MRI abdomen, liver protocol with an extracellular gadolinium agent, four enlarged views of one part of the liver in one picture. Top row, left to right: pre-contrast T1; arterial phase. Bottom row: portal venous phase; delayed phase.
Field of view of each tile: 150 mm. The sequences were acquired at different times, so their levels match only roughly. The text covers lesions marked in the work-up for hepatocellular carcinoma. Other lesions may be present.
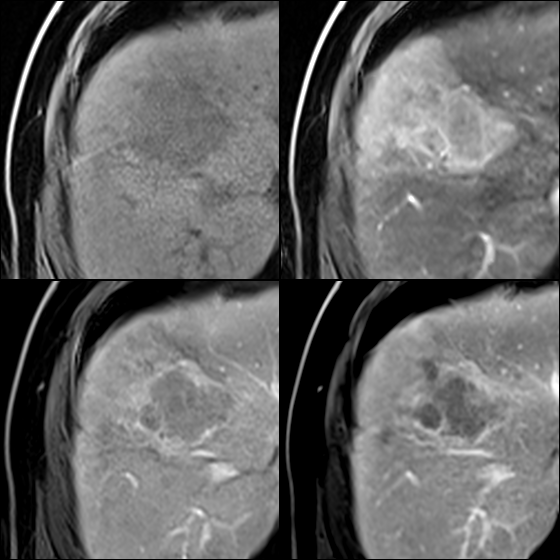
FINDINGS: A 70 mm lesion in segment 8 is seen. It has low signal on pre-contrast T1. It is hyperenhancing in the arterial phase. It washes out in the portal venous phase and has an enhancing capsule. It shows washout in the delayed phase.
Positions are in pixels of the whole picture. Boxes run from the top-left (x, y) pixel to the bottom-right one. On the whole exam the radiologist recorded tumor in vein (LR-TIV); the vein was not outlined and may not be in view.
Position of the lesion on the portal venous phase tile: (140, 362) to (236, 450). Position of the lesion on the pre-contrast T1 tile: (131, 80) to (226, 163).
IMPRESSION: 70 mm segment 8 lesion. Also recorded: mosaic architecture, blood products in the lesion and necrosis. Recorded as hepatocellular carcinoma.